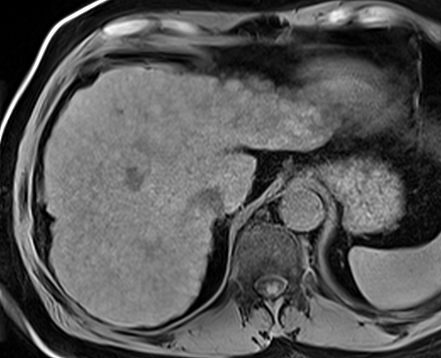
MRI of the liver with an extracellular gadolinium agent, one level of the liver on four sequences.
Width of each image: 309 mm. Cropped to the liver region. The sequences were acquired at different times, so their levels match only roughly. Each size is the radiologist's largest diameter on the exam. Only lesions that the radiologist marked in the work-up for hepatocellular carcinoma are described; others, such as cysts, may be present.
1. Fat-suppressed T1 before contrast. The 10 mm segment II lesion cannot be told from the liver on pre-contrast T1.
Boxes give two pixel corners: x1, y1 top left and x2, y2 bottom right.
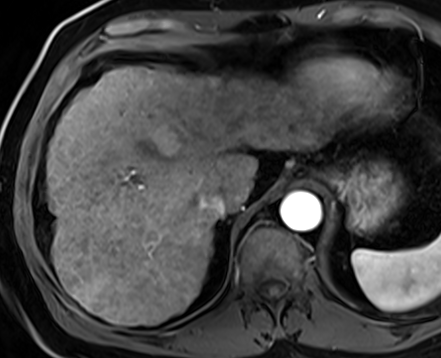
2. Arterial phase T1 with fat suppression. The lesion in segment II shows arterial phase hyperenhancement. The lesion in segment II lies within x1=209 y1=78 x2=220 y2=87.
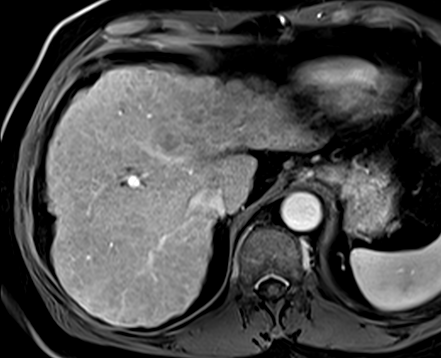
3. T1 fat-sat after contrast, portal venous phase. The lesion in segment II is not visible in the portal venous phase.
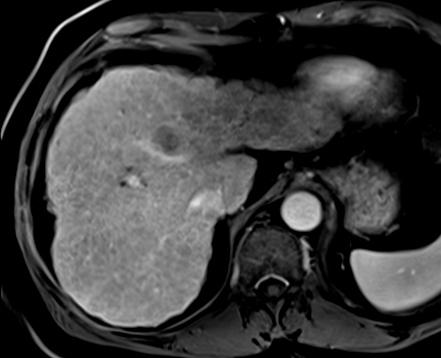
4. T1 fat-sat after contrast, delayed phase. The lesion in segment II has no correlate in the delayed phase.
Description: It is small, is seen only after contrast and enhances in the arterial phase without washout, which fits nodule-like arterial phase hyperenhancement (NAPH).
Impression: Lesion of 10 mm in segment II. Major features: arterial phase hyperenhancement. LI-RADS category LR-3 (intermediate probability of malignancy). Recorded as a presumed dysplastic nodule; not diagnosed as HCC. Also in view: a 31 mm lesion in segment IV (LR-5, HCC by imaging).